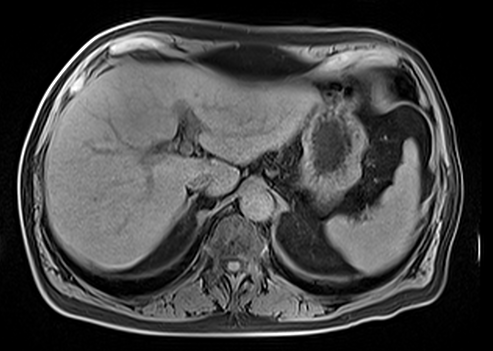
Liver MRI, axial slice.
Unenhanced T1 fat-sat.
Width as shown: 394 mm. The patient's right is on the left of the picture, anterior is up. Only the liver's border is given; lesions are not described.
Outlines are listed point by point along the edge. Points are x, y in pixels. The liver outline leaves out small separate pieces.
The outline of the liver runs through 153,58 172,58 174,60 186,61 198,68 213,72 218,76 234,82 281,83 287,80 297,80 299,82 314,83 320,87 321,95 317,102 307,110 301,124 288,142 279,148 248,160 239,168 242,178 240,180 240,185 236,189 224,193 193,193 179,207 171,221 164,228 151,248 147,250 139,260 136,260 125,267 90,267 84,264 66,245 52,223 44,204 44,162 46,160 52,127 66,105 74,98 82,87 91,80 119,63 135,60 151,60.